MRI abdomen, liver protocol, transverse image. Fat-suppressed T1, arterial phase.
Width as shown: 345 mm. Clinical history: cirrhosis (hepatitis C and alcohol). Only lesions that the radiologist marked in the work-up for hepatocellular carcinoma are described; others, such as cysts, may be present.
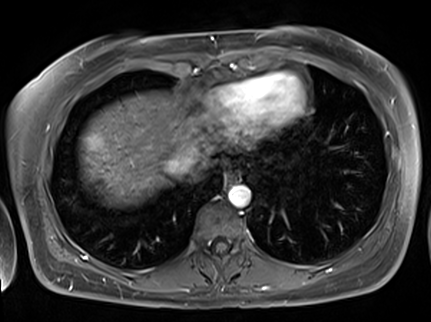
- Findings: 16 mm lesion in segment VIII. It shows arterial phase hyperenhancement.
- Impression: With all sequences, the radiologist's category is LR-5 (definitely HCC). Diagnosed as hepatocellular carcinoma on imaging.